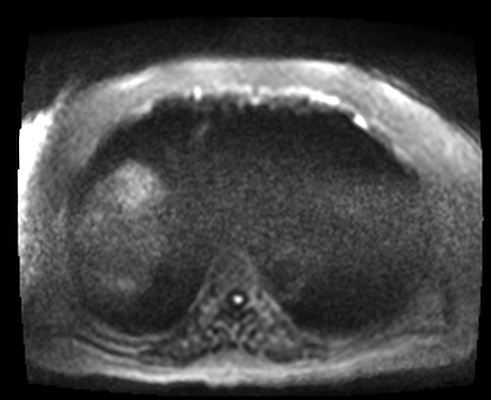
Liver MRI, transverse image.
DWI at high b-value (b = 800 s/mm²).
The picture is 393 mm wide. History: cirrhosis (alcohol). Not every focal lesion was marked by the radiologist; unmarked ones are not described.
- Findings: There is a 5.7 cm lesion in segment 8. It has high signal on high b-value diffusion. It is cut away from its widest part here.
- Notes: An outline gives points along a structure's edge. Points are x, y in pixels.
- Position: Outline of the lesion: 129,162 142,164 148,170 148,173 153,180 153,192 150,198 141,200 134,207 119,204 114,192 115,171.
- Impression: On the whole exam it was read as LI-RADS LR-5. Diagnosed as hepatocellular carcinoma on imaging.